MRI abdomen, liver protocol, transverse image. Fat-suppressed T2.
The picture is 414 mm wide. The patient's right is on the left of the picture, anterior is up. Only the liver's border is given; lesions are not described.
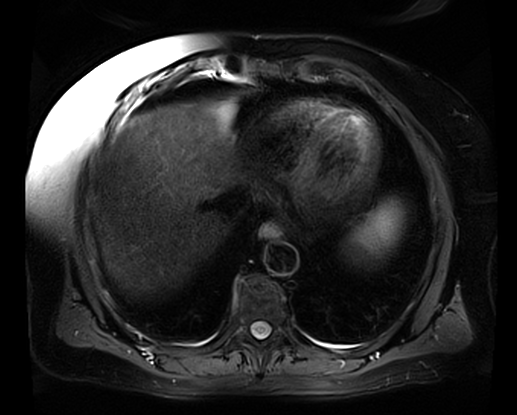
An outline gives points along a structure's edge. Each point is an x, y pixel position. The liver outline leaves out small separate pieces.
The liver's border passes through (193, 107) (203, 107) (215, 116) (219, 134) (221, 138) (228, 143) (236, 160) (238, 180) (231, 199) (225, 205) (227, 208) (227, 227) (219, 243) (205, 260) (177, 285) (169, 290) (164, 290) (158, 293) (140, 293) (126, 287) (118, 279) (109, 261) (106, 249) (106, 238) (101, 220) (101, 208) (103, 206) (104, 180) (108, 171) (112, 150) (124, 132) (141, 119) (155, 116) (168, 110).